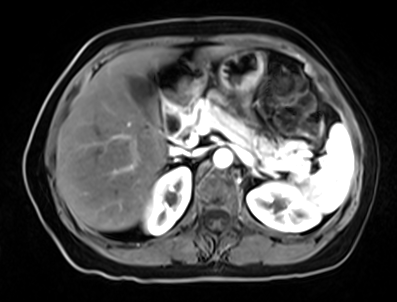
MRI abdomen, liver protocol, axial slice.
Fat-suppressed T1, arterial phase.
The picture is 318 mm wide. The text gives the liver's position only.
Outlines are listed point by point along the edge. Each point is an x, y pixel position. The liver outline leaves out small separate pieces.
The outline of the liver runs through 145,50 179,52 176,56 165,59 157,65 147,66 140,74 131,73 124,81 125,90 131,102 162,141 164,151 163,162 156,172 150,177 145,186 139,209 139,218 137,221 117,228 102,228 94,226 80,216 73,203 60,187 60,165 58,158 60,135 69,113 79,103 100,72 126,54. Another part of it: 219,48 238,49 227,51 215,57 200,57 203,50.